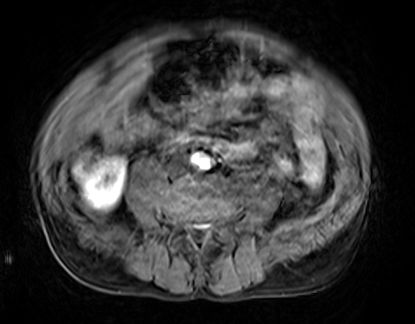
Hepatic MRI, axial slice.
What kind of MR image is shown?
Fat-suppressed T1, arterial phase.
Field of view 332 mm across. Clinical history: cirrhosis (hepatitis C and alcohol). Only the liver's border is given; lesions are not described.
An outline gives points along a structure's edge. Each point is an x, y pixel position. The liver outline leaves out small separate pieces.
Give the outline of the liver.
Liver outline: 140,62 143,63 142,74 134,89 121,99 99,123 93,127 82,127 83,118 102,98 113,83.